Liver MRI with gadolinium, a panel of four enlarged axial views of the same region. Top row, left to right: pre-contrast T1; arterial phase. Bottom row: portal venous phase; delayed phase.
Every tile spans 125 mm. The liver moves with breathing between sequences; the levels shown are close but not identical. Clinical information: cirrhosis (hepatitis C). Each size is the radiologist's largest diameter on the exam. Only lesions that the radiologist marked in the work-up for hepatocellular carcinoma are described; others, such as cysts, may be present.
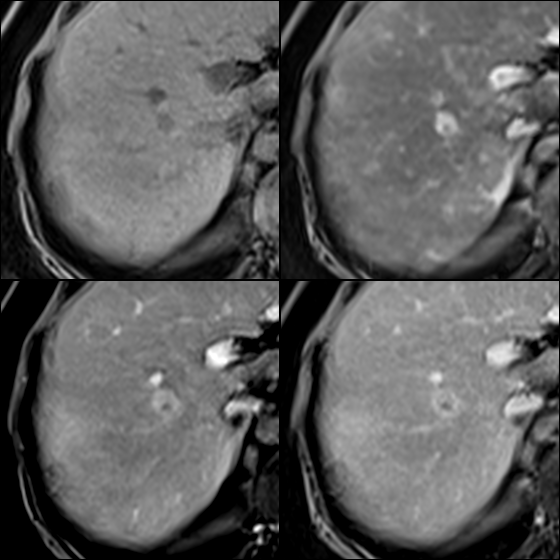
This image shows a 16 mm lesion in segment 8. It is darker than the liver on pre-contrast T1. It is hyperenhancing in the arterial phase. It stays brighter than the liver in the portal venous phase (no washout) and is bordered by an enhancing capsule. It does not wash out in the delayed phase.
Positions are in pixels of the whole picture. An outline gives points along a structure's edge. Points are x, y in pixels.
On the pre-contrast T1 tile, the outline of the lesion runs through 162,111 173,117 176,131 162,131 159,128 159,114. Major LI-RADS features recorded: arterial phase hyperenhancement and an enhancing capsule. Recorded diagnosis: HCC.